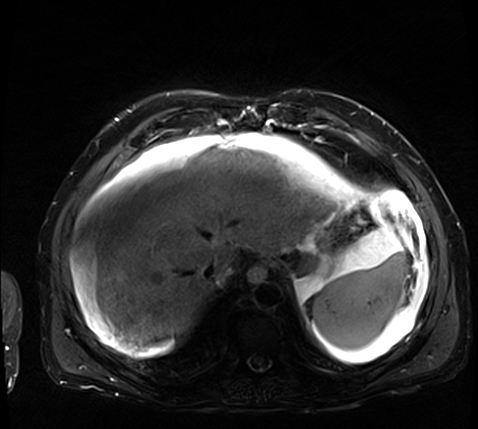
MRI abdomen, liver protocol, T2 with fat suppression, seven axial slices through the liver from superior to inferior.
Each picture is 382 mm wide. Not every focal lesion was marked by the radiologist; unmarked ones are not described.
1. A 15 mm observation in segment 7 can be seen on T2.
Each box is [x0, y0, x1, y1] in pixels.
The observation lies within [151, 270, 164, 283].
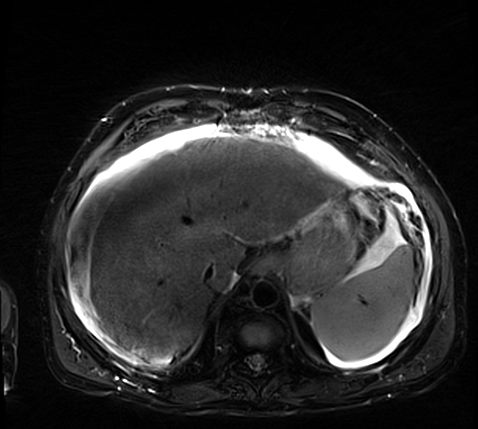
2.
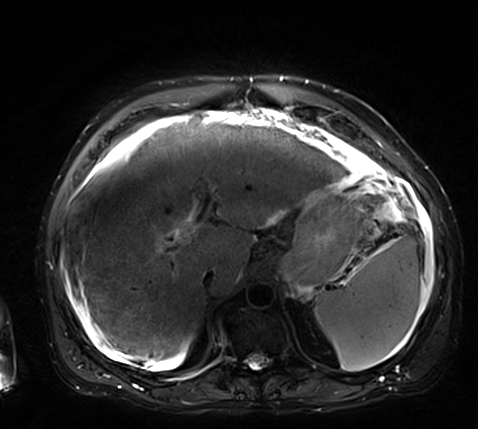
3.
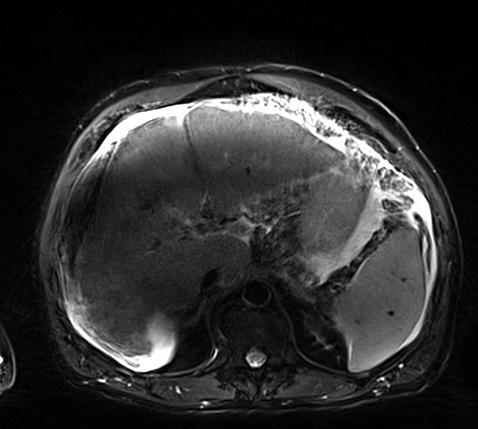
4.
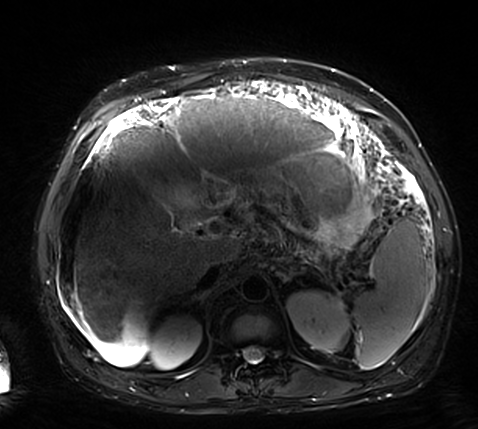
5.
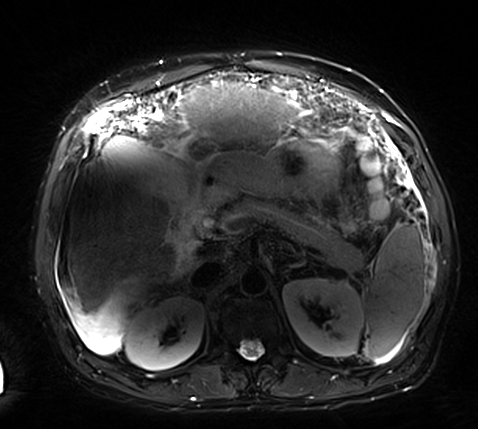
6.
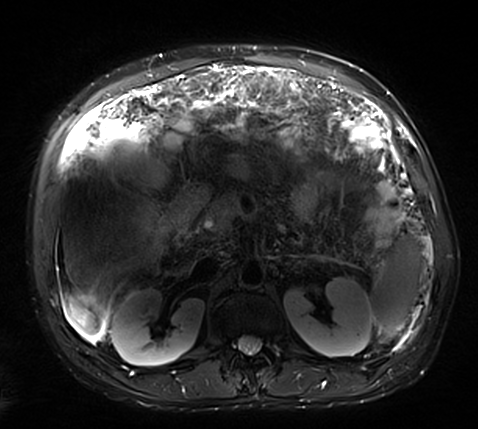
7.
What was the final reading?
Marked on the whole exam (one): observation of 15 mm in segment 7, LR-5, biopsy-proven HCC. Recorded pattern: single tumor; Barcelona criteria: very early stage. Background: cirrhosis. The radiologist recorded moderate cirrhotic distortion.